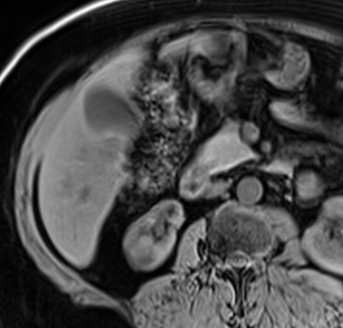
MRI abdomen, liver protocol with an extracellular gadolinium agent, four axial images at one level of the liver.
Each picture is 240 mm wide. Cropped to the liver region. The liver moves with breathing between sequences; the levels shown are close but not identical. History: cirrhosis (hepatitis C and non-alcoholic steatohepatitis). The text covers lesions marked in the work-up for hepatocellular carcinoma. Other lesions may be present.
(1/4) Pre-contrast T1 with fat suppression. A nodule of 18 mm in segment V is darker than the liver on pre-contrast T1.
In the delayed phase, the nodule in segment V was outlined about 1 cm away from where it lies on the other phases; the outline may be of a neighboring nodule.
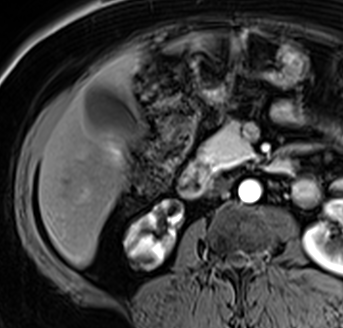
(2/4) T1 fat-sat after contrast, arterial phase. The nodule shows arterial phase hyperenhancement.
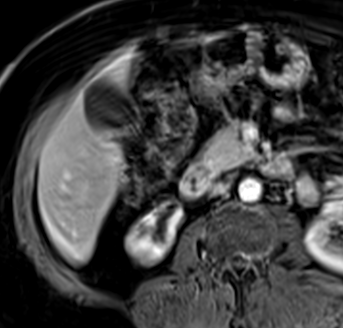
(3/4) Fat-suppressed T1, portal venous phase. The nodule remains hyperintense to the liver in the portal venous phase without washout and shows no capsule.
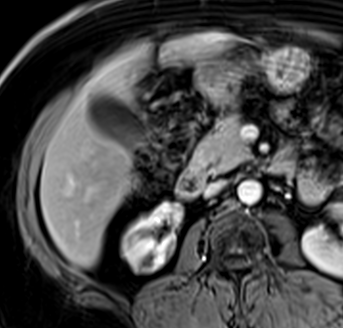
(4/4) T1 fat-sat after contrast, delayed phase. The nodule is about isointense to the liver in the delayed phase.
Findings: These views pass off its widest part.
IMPRESSION: Nodule of 18 mm in segment V. LI-RADS LR-5. HCC by imaging criteria.